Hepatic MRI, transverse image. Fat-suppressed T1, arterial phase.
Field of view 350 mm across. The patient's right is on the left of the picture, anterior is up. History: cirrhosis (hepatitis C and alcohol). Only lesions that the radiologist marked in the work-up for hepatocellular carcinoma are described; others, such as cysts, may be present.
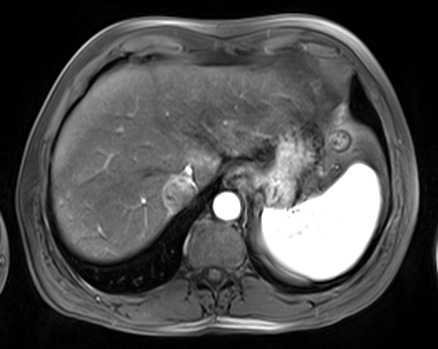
- Findings: There is a 3.2 cm observation in segment VII. It is hyperenhancing in the arterial phase.
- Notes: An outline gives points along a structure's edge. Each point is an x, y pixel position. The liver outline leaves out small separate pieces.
- Impression: On the whole exam it was read as LR-5, definitely HCC. Tissue diagnosis: moderately differentiated HCC.
The liver's border passes through 128,67 257,67 259,69 271,69 299,77 302,82 308,84 313,89 315,97 303,113 296,118 286,121 270,137 262,140 254,150 244,155 234,155 232,153 228,153 227,150 220,152 219,163 204,185 195,194 194,198 188,204 173,212 164,221 160,229 145,244 124,256 111,259 97,259 81,254 67,239 62,229 57,210 55,157 59,146 62,143 62,138 67,128 67,124 77,113 82,103 94,87 109,74 116,70 126,69.